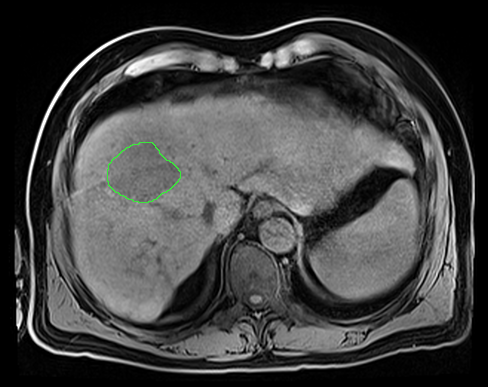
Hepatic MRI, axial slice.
Fat-suppressed T1 before contrast.
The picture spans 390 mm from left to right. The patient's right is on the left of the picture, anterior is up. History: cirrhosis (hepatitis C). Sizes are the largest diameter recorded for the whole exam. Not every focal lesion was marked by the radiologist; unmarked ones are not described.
{"findings": "This image shows a 70 mm segment 8 mass. It has low signal on pre-contrast T1.",
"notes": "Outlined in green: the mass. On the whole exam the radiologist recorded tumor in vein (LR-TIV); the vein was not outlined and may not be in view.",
"impression": "Recorded as hepatocellular carcinoma."}